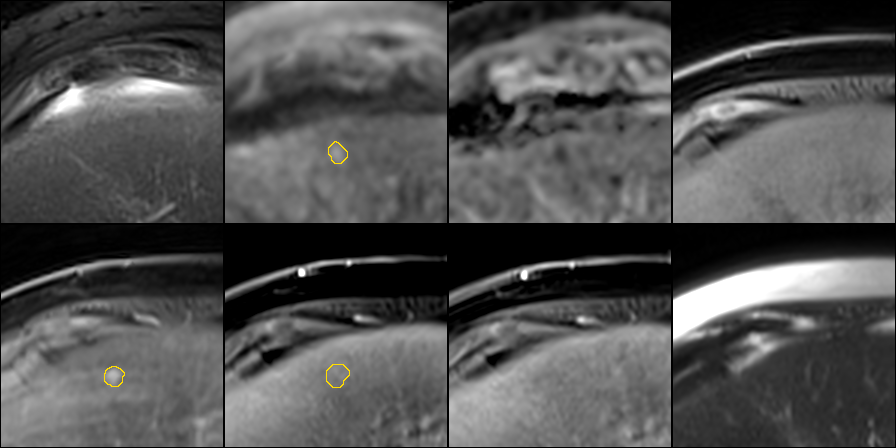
Hepatic MRI with an extracellular gadolinium agent, a panel of eight enlarged axial views of the same region.
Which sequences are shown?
Top row, left to right: fat-suppressed T2; high-b DWI; ADC map; pre-contrast T1. Bottom row: arterial phase; portal venous phase; delayed phase; T2 HASTE.
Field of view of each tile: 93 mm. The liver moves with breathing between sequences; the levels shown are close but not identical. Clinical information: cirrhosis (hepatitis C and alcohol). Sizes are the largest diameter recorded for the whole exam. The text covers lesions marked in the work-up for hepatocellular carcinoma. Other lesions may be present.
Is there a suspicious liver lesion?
A 9 mm segment IV lesion is seen. It is hyperintense on high b-value diffusion. It is hyperenhancing in the arterial phase. It is about isointense to the liver in the portal venous phase and shows no capsule. It is not visible on T2, on the ADC map, on pre-contrast T1 or in the delayed phase. Washout in the portal venous phase was recorded for this lesion and is subtle at most on these views.
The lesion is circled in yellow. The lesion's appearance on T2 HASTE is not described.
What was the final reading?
9 mm lesion in segment IV. Major LI-RADS features recorded: arterial phase hyperenhancement and washout. LI-RADS category LR-4 (probably HCC). Recorded as a presumed dysplastic nodule; not diagnosed as HCC.